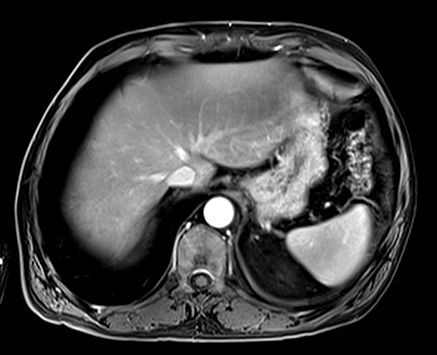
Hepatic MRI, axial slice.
T1 fat-sat after contrast, portal venous phase.
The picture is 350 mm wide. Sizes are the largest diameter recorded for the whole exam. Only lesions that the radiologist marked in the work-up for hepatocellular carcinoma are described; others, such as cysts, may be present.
Conclusion: This patient had no HCC. Chronic liver disease without cirrhosis.
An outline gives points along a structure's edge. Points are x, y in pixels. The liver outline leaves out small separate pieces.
Liver outline: (269, 60) (276, 60) (282, 63) (297, 81) (294, 111) (282, 136) (273, 148) (260, 160) (246, 165) (232, 165) (230, 163) (217, 162) (206, 154) (201, 154) (200, 157) (214, 168) (212, 174) (204, 185) (196, 184) (197, 172) (191, 165) (179, 165) (163, 179) (162, 181) (165, 184) (165, 189) (147, 209) (147, 212) (143, 216) (137, 240) (134, 241) (134, 244) (129, 249) (117, 254) (110, 254) (108, 252) (99, 252) (92, 248) (81, 237) (68, 214) (69, 191) (71, 189) (71, 183) (78, 163) (92, 137) (92, 134) (105, 111) (118, 93) (134, 83) (177, 69) (186, 69) (193, 66) (252, 65) (258, 62) (267, 62).